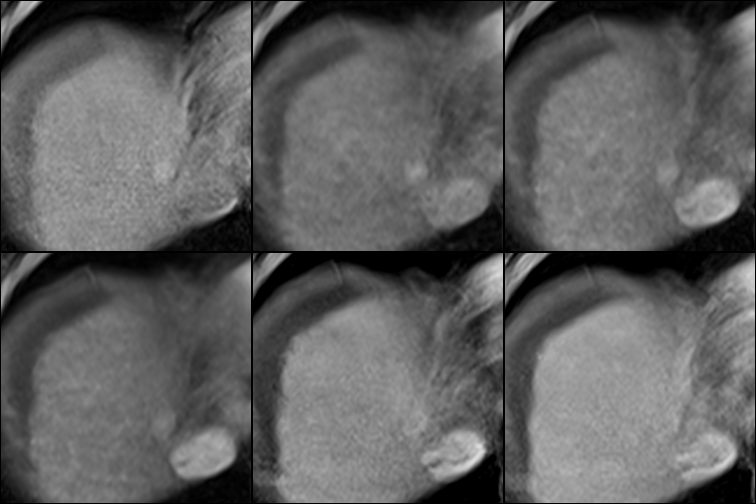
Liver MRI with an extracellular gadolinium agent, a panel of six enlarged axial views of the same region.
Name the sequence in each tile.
Tiles from left to right. Upper row: pre-contrast T1; arterial phase, first of three in one breath-hold; second of three arterial acquisitions. Lower row: third of three arterial acquisitions; portal venous phase; delayed phase.
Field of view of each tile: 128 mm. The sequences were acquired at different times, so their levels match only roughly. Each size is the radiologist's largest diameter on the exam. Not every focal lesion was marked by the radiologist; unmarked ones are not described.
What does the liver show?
This image shows a 16 mm observation in segment 8. It is brighter than the liver on pre-contrast T1. It is brighter than the liver in the arterial phase. It has nearly the same signal as the liver in the portal venous phase. It is about isointense to the liver in the delayed phase. An enhancing capsule was recorded for this lesion. Washout was recorded for this lesion and is subtle at most on these views.
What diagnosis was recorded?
16 mm segment 8 observation. Major features: arterial phase hyperenhancement, washout and an enhancing capsule. LR-5 (definitely HCC). HCC by imaging criteria.